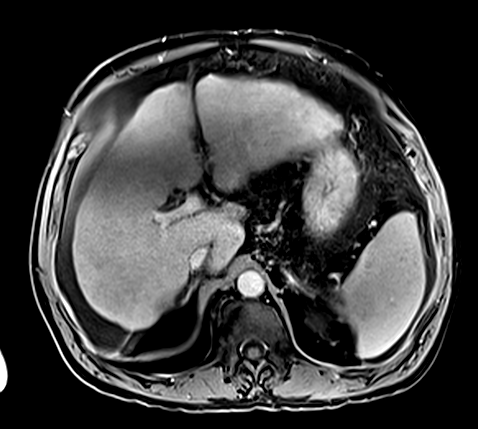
Hepatic MRI, axial image.
T1 fat-sat after contrast, portal venous phase.
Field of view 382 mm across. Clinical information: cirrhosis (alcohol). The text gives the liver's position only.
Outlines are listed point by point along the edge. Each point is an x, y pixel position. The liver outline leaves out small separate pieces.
Liver outline: 171,86 190,87 188,104 198,145 198,174 194,180 186,185 179,185 171,190 160,201 152,212 152,221 161,230 171,232 184,222 196,217 223,215 239,227 244,235 229,253 224,263 214,272 212,271 212,265 217,250 216,241 205,241 199,244 196,249 188,250 185,253 186,280 175,294 172,305 158,313 147,324 127,326 93,308 81,291 74,270 72,255 76,238 77,211 91,179 141,103 151,94. Another part of it: 209,78 220,79 222,81 261,84 263,86 286,87 291,91 297,92 309,102 324,110 328,115 336,119 341,127 334,134 309,142 291,152 285,158 262,170 253,170 245,177 240,185 222,188 212,176 209,154 205,145 204,129 200,118 199,104 197,102 196,87 202,81.